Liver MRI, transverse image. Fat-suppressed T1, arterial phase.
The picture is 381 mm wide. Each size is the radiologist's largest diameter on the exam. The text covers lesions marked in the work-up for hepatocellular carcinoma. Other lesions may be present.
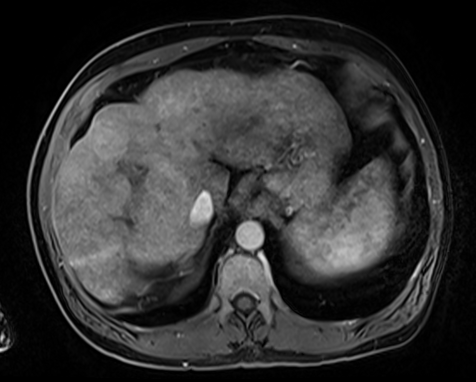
{"findings": "Observation of 2.8 cm in segment VIII. It is brighter than the liver in the arterial phase.",
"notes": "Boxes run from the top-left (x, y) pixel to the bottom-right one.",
"position": "Position of the observation: (95, 130) to (125, 158). A second reader placed it within (94, 130) to (124, 156).", "impression": "Reading of the full exam: LR-5, definitely HCC. Diagnosed as hepatocellular carcinoma on imaging."}